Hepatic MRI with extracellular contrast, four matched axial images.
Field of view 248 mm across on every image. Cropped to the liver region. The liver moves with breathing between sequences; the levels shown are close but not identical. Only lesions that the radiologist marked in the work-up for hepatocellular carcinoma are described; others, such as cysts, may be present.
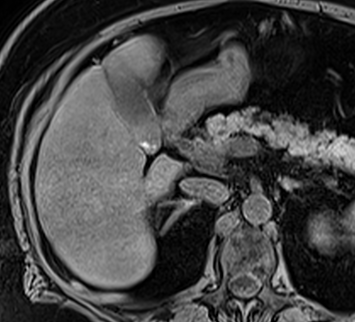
Image 1: Fat-suppressed T1 before contrast.
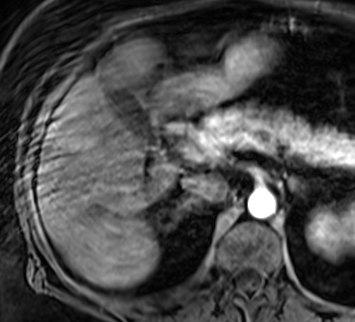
Image 2: Fat-suppressed T1, arterial phase.
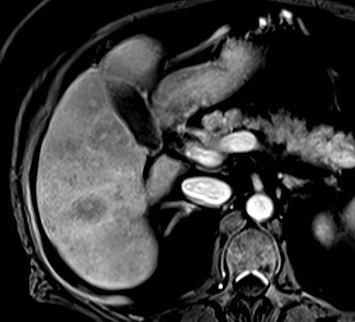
Image 3: T1 fat-sat after contrast, portal venous phase.
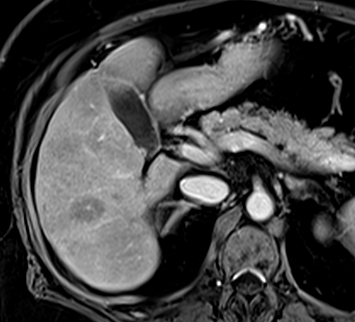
Image 4: T1 fat-sat after contrast, delayed phase.
IMPRESSION: This patient had no HCC. Known cirrhosis.